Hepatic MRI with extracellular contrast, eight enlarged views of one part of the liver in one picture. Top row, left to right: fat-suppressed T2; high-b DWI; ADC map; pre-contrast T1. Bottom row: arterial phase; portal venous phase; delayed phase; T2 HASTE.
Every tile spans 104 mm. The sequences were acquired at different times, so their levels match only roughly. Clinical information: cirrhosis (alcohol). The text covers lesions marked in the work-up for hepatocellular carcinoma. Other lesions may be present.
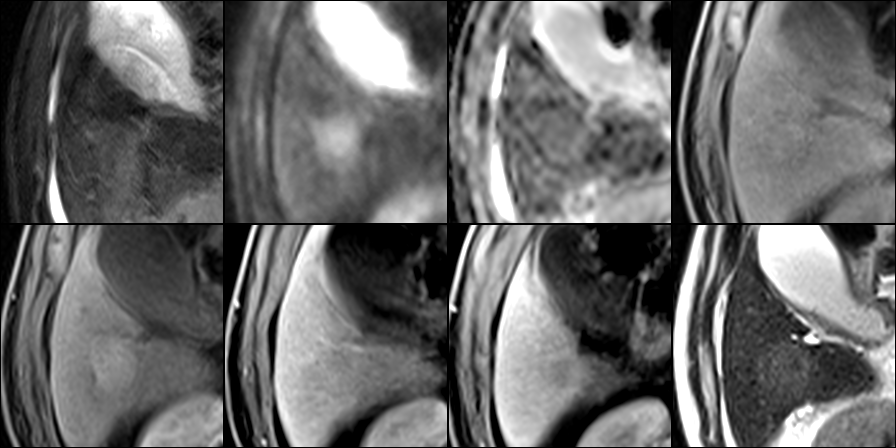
A lesion of 30 mm in segment V is seen. It has high signal on high b-value diffusion. It can be seen on the ADC map. It has nearly the same signal as the liver on pre-contrast T1. It enhances more than the liver in the arterial phase. It washes out in the delayed phase. These views pass off its widest part.
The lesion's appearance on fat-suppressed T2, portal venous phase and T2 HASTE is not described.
LI-RADS LR-5. Diagnosed as hepatocellular carcinoma on imaging.